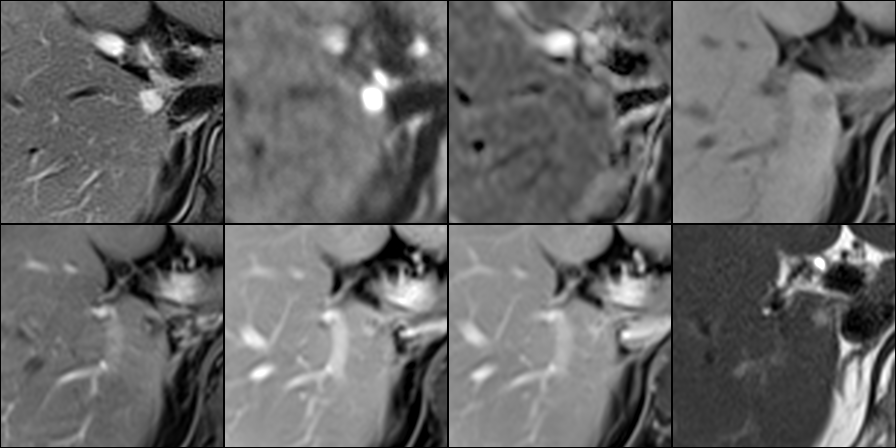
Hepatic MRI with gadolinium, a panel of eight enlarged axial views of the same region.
Top row, left to right: fat-suppressed T2; high-b DWI; ADC map; pre-contrast T1. Bottom row: arterial phase; portal venous phase; delayed phase; T2 HASTE.
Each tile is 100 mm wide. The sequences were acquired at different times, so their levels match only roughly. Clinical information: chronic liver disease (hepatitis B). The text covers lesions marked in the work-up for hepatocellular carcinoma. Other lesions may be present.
This image shows a 14 mm lesion in segment 5. It is hyperintense on T2. It is hypointense on pre-contrast T1. It is darker than the liver in the arterial phase. It has nearly the same signal as the liver in the portal venous phase. It shows no washout in the delayed phase and shows no capsule. It has no correlate on the ADC map.
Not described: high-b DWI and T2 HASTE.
LI-RADS LR-2. Final label: hemangioma.